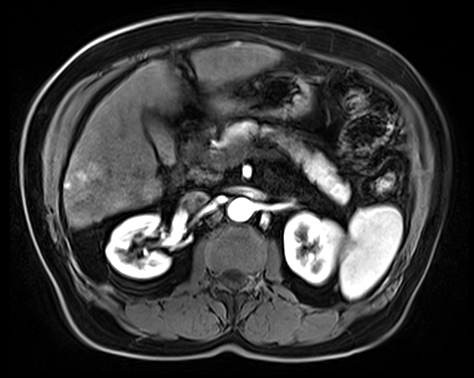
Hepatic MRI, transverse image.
Fat-suppressed T1, arterial phase.
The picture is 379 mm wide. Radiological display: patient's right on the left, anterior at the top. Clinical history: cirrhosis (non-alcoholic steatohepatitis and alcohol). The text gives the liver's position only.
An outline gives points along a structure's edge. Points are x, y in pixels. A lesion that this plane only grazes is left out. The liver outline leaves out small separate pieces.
The outline of the liver runs through (149, 64) (172, 65) (184, 82) (188, 93) (182, 103) (171, 113) (161, 113) (153, 107) (148, 106) (142, 115) (142, 130) (147, 141) (150, 156) (153, 160) (151, 170) (156, 178) (156, 194) (148, 201) (141, 202) (139, 204) (129, 204) (114, 208) (102, 214) (95, 220) (87, 223) (74, 223) (66, 205) (65, 179) (72, 161) (80, 148) (81, 141) (93, 120) (105, 107) (106, 103) (118, 91) (118, 89) (134, 73). A separate part of the liver in this plane: (234, 46) (262, 47) (272, 52) (276, 52) (279, 55) (279, 59) (241, 77) (235, 77) (224, 82) (209, 83) (207, 85) (200, 86) (197, 68) (192, 58) (193, 56) (204, 52) (216, 52) (218, 50) (224, 50).